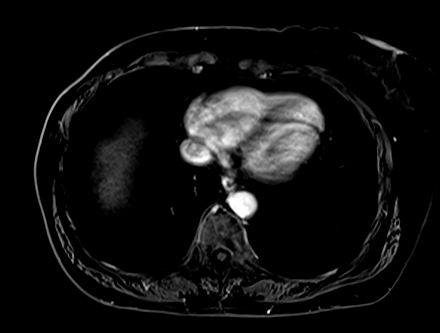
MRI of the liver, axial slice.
T1 fat-sat after contrast, portal venous phase.
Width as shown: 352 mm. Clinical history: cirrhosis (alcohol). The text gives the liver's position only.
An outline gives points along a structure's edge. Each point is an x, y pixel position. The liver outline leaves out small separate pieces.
The outline of the liver runs through 128,112 142,112 150,117 151,120 150,147 144,167 144,178 134,203 126,212 119,215 105,215 96,208 90,193 89,169 92,163 93,147 96,139 101,133 114,120.